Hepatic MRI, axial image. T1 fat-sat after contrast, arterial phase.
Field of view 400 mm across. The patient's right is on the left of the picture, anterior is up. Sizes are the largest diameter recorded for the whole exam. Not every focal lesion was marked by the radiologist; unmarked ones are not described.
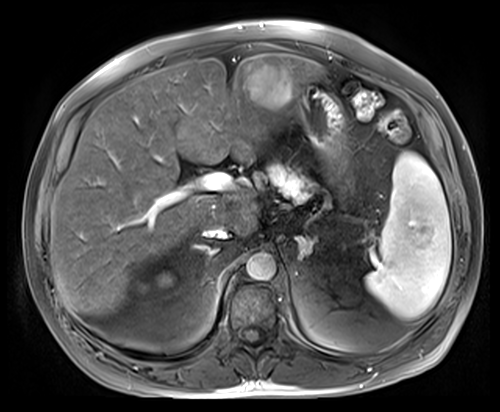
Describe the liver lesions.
A 42 mm segment 3 lesion is seen. It shows arterial phase hyperenhancement.
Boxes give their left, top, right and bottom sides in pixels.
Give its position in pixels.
The lesion lies within left=248, top=66, right=290, bottom=109.
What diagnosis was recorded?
Reading of the full exam: LI-RADS LR-5. HCC by imaging criteria.